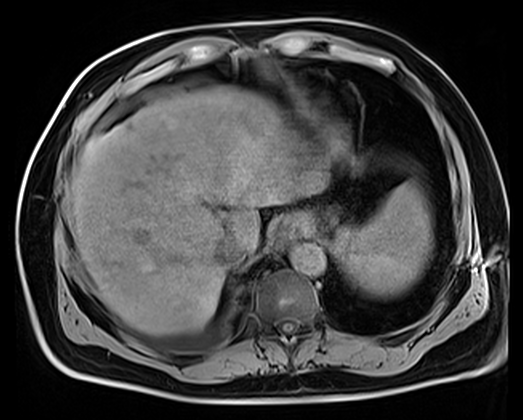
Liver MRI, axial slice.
Fat-suppressed T1 before contrast.
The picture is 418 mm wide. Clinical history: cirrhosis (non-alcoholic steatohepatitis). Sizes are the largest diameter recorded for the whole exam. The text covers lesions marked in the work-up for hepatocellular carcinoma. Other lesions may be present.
Description: A segment 2 observation is seen. It has nearly the same signal as the liver on pre-contrast T1. This slice passes off its center.
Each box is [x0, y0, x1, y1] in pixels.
The observation lies within [167, 119, 179, 130].
IMPRESSION: On the whole exam it was read as LR-4, probably HCC. The radiologist's working diagnosis was a dysplastic nodule.